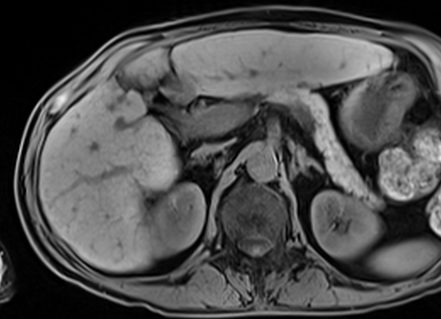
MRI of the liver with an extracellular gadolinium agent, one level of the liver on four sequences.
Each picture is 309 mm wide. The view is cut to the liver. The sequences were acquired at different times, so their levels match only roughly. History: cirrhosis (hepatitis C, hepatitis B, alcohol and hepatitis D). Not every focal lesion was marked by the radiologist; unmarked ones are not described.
Image 1: Pre-contrast T1 with fat suppression. A lesion of 2.6 cm in segment 3 is hypointense on pre-contrast T1.
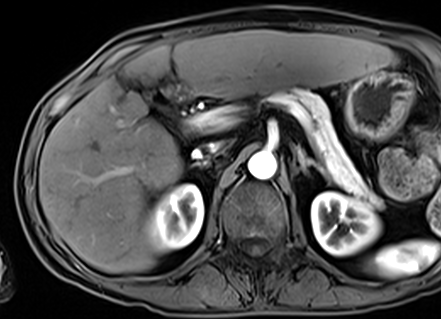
Image 2: Fat-suppressed T1, arterial phase. The lesion is darker than the liver in the arterial phase.
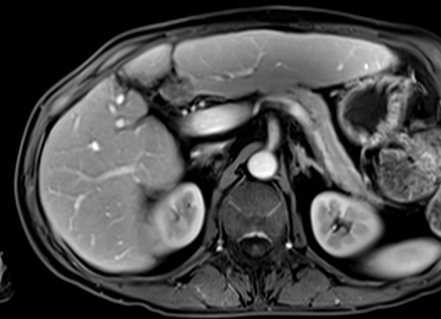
Image 3: Portal venous phase T1 with fat suppression. The lesion shows washout in the portal venous phase.
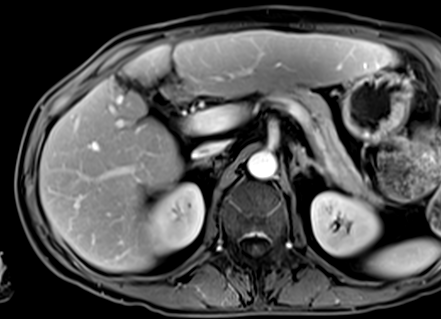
Image 4: Fat-suppressed T1, delayed phase. The lesion is darker than the liver in the delayed phase (washout).
An enhancing capsule was recorded for this lesion. Arterial phase hyperenhancement was recorded for this lesion but is not obvious on these images. These views pass off its widest part. Major features: arterial phase hyperenhancement, washout and an enhancing capsule. LR-5 (definitely HCC). Biopsy showed poorly differentiated hepatocellular carcinoma.